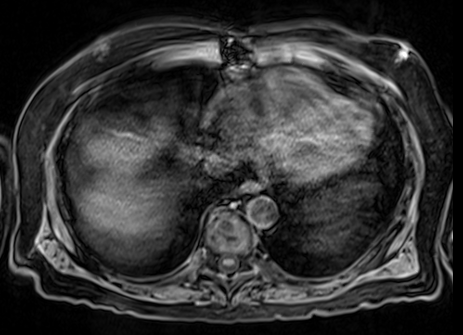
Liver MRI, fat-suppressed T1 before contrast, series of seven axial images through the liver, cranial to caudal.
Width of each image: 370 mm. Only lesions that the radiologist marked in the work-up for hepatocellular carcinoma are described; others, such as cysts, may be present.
(1/7)
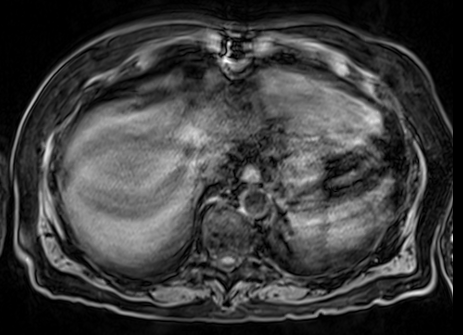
(2/7)
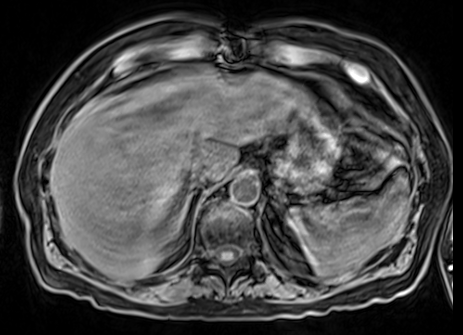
(3/7) A lesion in segments 2 and 4 has nearly the same signal as the liver on pre-contrast T1.
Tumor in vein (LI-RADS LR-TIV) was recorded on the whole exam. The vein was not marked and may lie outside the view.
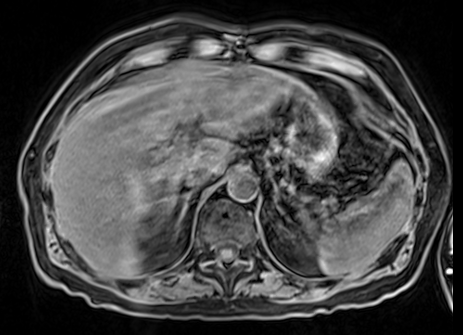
(4/7) The lesion is seen again.
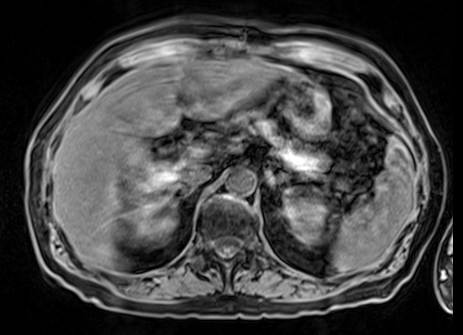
(5/7)
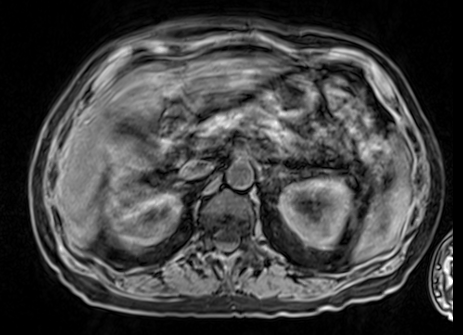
(6/7)
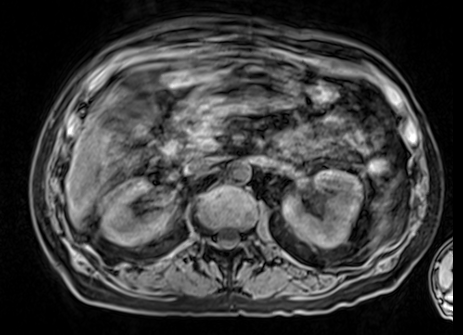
(7/7)
Marked on the whole exam (one): lesion in segments 2 and 4, biopsy-proven HCC. Recorded pattern: single tumor; Barcelona criteria: early stage. Known cirrhosis. Background liver as recorded for the exam: mild cirrhotic distortion.